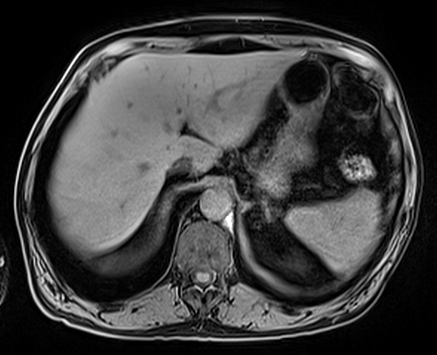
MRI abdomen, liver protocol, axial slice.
Pre-contrast T1 with fat suppression.
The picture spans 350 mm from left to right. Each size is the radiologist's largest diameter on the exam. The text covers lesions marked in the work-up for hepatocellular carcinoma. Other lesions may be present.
IMPRESSION: This patient had no HCC. Chronic liver disease without cirrhosis.